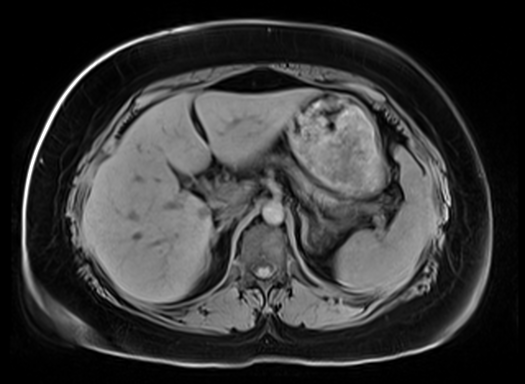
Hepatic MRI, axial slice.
Unenhanced T1 fat-sat.
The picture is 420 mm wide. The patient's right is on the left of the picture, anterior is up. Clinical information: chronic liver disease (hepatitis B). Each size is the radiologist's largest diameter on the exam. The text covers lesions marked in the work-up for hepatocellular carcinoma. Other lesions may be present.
- Findings: A 14 mm segment V nodule is seen. It has low signal on pre-contrast T1.
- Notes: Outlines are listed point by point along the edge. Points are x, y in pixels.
- Position: Outline of the nodule: 200,207 207,207 209,209 209,215 205,219 201,219 199,217.